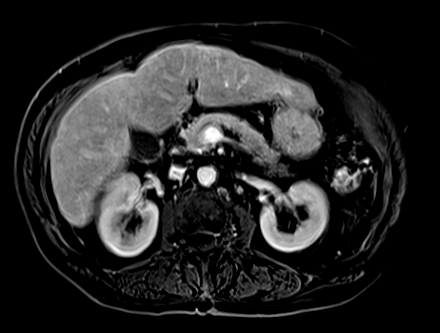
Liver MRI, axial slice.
Fat-suppressed T1, portal venous phase.
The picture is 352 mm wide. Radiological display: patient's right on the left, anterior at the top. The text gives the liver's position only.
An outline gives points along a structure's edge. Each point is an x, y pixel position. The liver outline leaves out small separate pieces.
Liver outline: 177,48 208,50 228,54 256,69 285,77 292,82 297,92 264,95 248,99 197,101 197,89 200,80 193,77 189,80 189,94 193,101 188,101 178,113 166,122 155,128 150,128 129,119 126,122 126,151 119,166 108,171 98,182 91,207 86,215 74,217 67,214 62,208 62,203 56,191 54,153 57,136 69,113 99,87 119,78 127,77 144,68 162,54.